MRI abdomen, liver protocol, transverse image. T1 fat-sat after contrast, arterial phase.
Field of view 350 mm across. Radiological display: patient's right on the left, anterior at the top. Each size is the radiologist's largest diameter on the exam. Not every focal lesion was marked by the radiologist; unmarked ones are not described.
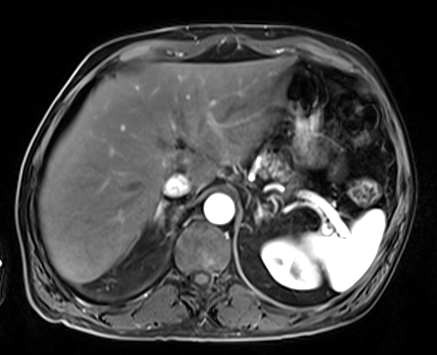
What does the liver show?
No HCC was found on this exam. No cirrhosis was recorded.
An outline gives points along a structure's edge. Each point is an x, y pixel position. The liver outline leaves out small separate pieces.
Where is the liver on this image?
Liver outline: 282,59 291,59 291,62 274,87 268,112 260,131 244,152 232,159 212,159 215,171 202,181 199,181 185,168 178,168 170,172 162,179 156,198 148,214 134,231 124,247 106,266 95,274 81,279 73,278 67,275 60,268 52,249 50,236 45,222 45,197 49,176 59,149 75,128 94,94 109,78 123,72 152,68 155,66 240,65.